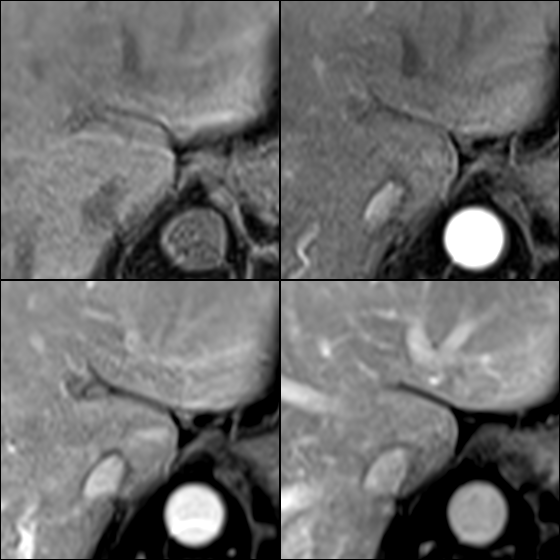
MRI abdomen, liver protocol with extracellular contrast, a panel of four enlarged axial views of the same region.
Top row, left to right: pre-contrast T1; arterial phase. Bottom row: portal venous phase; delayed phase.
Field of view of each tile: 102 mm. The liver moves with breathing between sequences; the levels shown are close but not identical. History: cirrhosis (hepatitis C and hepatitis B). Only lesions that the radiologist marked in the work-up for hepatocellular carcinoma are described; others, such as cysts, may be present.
This image shows a nodule of 1.4 cm in segment I. It enhances more than the liver in the arterial phase. It remains hyperintense to the liver in the portal venous phase without washout and has no enhancing capsule. It is about isointense to the liver in the delayed phase. It cannot be told from the liver on pre-contrast T1. These views pass off its widest part.
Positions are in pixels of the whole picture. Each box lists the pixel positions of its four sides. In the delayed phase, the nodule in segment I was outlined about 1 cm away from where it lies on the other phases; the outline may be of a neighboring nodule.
On the delayed phase tile, the nodule lies within left=423, top=433, right=443, bottom=446. Major LI-RADS features recorded: arterial phase hyperenhancement and washout. LI-RADS LR-5. HCC by imaging criteria.